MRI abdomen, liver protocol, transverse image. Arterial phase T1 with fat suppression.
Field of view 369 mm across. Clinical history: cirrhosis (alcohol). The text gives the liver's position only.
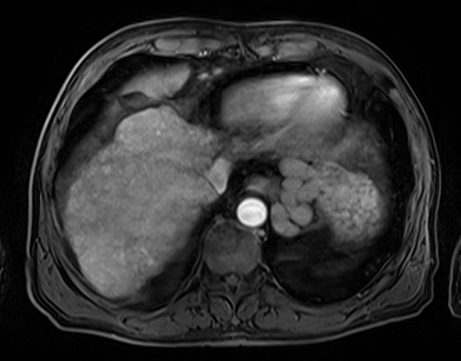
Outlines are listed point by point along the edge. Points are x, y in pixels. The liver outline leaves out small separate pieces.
The liver's border passes through 161,109 169,110 184,125 205,131 220,145 232,141 246,141 279,130 306,130 326,135 356,133 362,135 370,144 377,160 369,164 349,164 338,158 308,159 294,155 279,155 274,150 259,151 248,156 237,156 232,159 223,155 214,156 201,171 214,195 195,207 186,223 178,247 166,254 160,260 157,268 142,279 128,294 109,295 96,288 89,280 70,240 67,224 69,192 88,164 116,139 124,122 138,114 153,113.